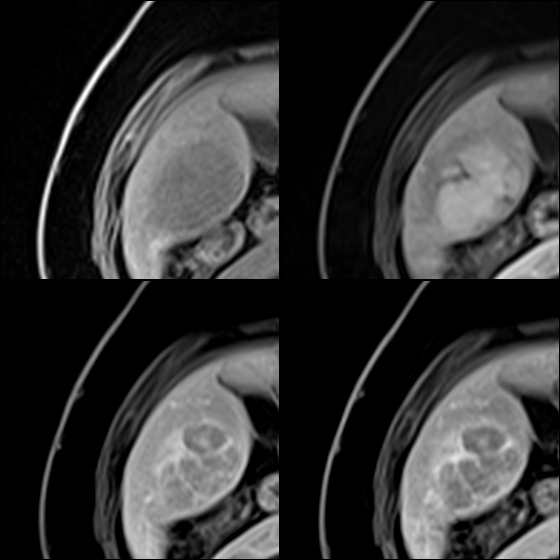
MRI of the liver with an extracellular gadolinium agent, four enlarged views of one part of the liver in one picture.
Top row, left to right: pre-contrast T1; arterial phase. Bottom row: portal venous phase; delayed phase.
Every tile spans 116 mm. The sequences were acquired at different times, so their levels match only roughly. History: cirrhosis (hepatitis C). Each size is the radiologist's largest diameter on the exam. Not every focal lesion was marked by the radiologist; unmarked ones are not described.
A 47 mm lesion in segment V is seen. It is hypointense on pre-contrast T1. It shows arterial phase hyperenhancement. It is darker than the liver in the portal venous phase (washout) and is bordered by an enhancing capsule. It is darker than the liver in the delayed phase (washout).
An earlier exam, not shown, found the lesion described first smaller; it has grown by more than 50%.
Major LI-RADS features recorded: arterial phase hyperenhancement, washout, an enhancing capsule and threshold growth. Further features on the exam: mosaic architecture. LR-5, definitely HCC. Biopsy: well differentiated hepatocellular carcinoma.